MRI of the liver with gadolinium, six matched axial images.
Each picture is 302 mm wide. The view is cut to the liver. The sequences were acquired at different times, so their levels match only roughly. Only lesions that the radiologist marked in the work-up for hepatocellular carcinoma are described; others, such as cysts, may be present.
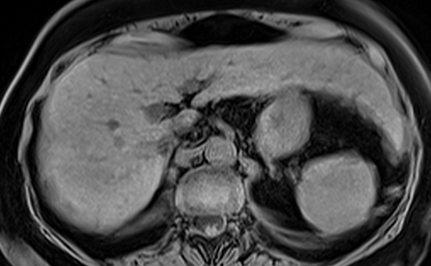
1. Unenhanced T1 fat-sat. A 1.6 cm segment 8 nodule is darker than the liver on pre-contrast T1.
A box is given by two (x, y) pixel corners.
Position of the nodule: (115, 135)-(125, 147).
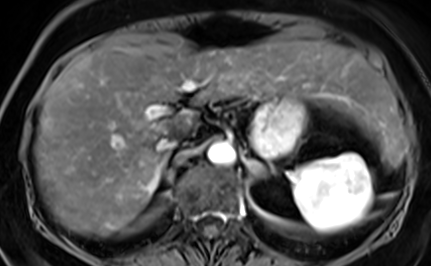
2. Fat-suppressed T1, arterial phase. The nodule shows arterial phase hyperenhancement. Bounding box of the nodule: (111, 134)-(125, 148).
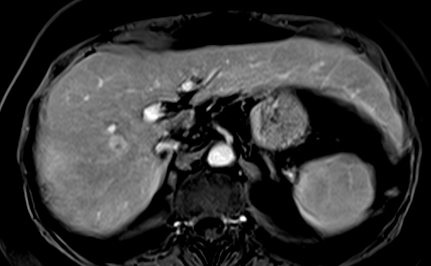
3. T1 fat-sat after contrast, portal venous phase. The nodule remains hyperintense to the liver in the portal venous phase without washout and has an enhancing capsule. The nodule lies within (111, 134)-(127, 155).
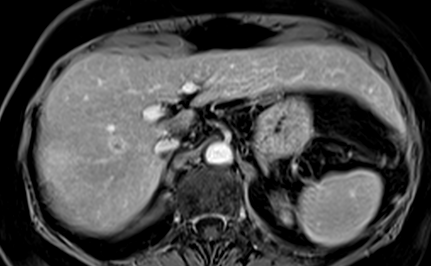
4. T1 fat-sat after contrast, delayed phase. The nodule shows no washout in the delayed phase and has an enhancing capsule. Bounding box of the nodule: (108, 135)-(124, 153).
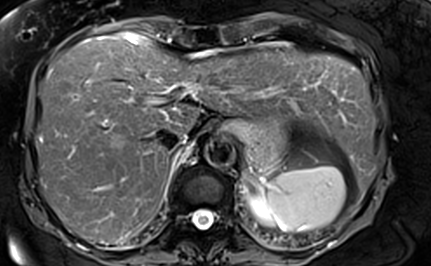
5. Fat-suppressed T2. The nodule has high signal on T2. The nodule lies within (111, 134)-(124, 148).
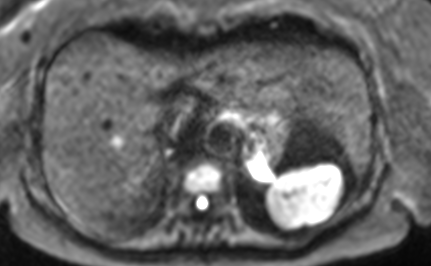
6. Diffusion-weighted, high b-value (b = 800). The nodule has high signal on high b-value diffusion. Position of the nodule: (112, 136)-(123, 147).
IMPRESSION: Nodule of 1.6 cm in segment 8. Major features: arterial phase hyperenhancement and an enhancing capsule. Recorded as hepatocellular carcinoma.